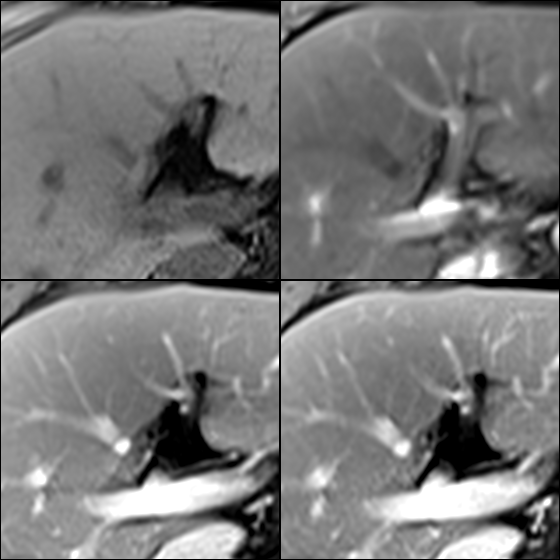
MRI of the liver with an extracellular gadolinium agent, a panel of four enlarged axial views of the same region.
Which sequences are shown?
Top row, left to right: pre-contrast T1; arterial phase. Bottom row: portal venous phase; delayed phase.
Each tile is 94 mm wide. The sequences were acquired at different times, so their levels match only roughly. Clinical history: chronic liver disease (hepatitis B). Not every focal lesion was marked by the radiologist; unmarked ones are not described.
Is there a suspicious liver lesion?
No hepatocellular carcinoma was diagnosed in this patient.